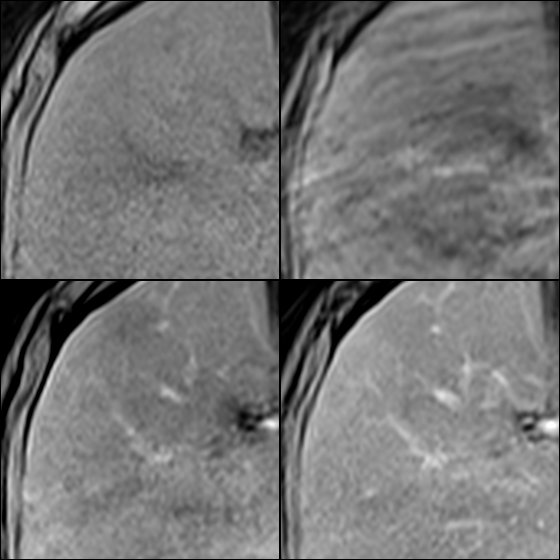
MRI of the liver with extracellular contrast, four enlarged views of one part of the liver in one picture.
Top row, left to right: pre-contrast T1; arterial phase. Bottom row: portal venous phase; delayed phase.
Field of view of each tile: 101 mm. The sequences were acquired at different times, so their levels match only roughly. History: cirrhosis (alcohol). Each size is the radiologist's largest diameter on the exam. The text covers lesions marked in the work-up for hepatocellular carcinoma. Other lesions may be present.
This patient had no HCC.